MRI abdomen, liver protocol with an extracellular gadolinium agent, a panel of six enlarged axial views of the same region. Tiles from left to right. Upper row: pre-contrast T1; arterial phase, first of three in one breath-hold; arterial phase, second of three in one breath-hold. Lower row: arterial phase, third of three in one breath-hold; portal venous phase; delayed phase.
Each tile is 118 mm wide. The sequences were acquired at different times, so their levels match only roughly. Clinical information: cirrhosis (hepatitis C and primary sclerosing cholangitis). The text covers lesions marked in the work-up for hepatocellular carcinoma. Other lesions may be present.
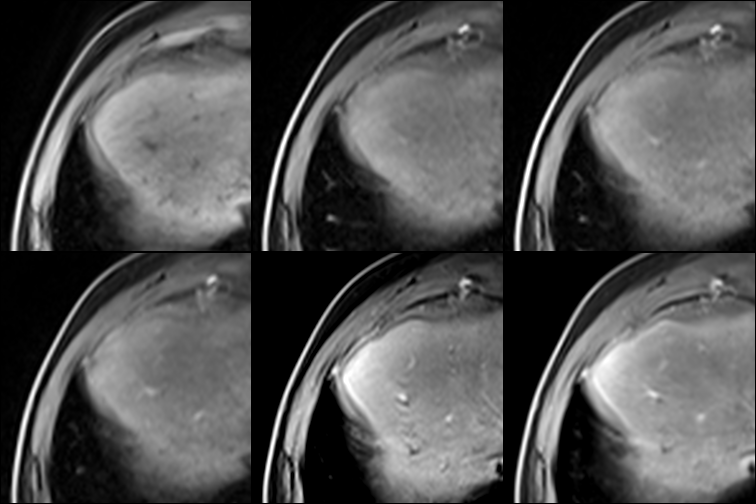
Summary: No HCC was found on this exam.